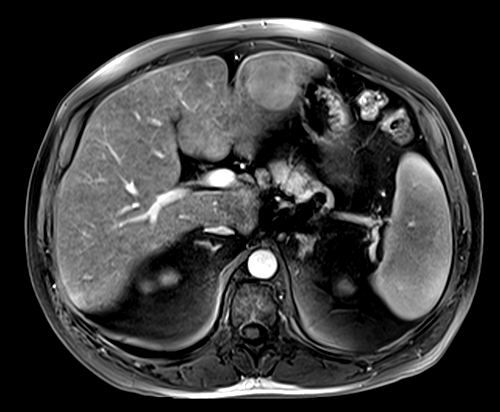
MRI abdomen, liver protocol, axial image.
Fat-suppressed T1, portal venous phase.
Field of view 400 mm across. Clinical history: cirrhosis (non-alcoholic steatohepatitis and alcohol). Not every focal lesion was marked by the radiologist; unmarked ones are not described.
FINDINGS: This image shows a 42 mm segment III lesion. It is brighter than the liver in the portal venous phase and has an enhancing capsule. The radiologist also recorded washout in the portal venous phase, which is hard to see on this image.
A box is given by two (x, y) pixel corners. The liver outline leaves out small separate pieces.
Summary: On the whole exam it was read as LI-RADS LR-5. HCC by imaging criteria.
Bounding box of the liver: (60, 52)-(322, 310).